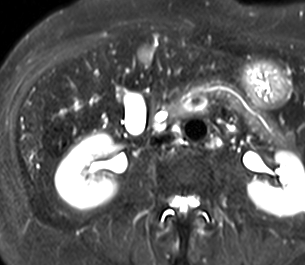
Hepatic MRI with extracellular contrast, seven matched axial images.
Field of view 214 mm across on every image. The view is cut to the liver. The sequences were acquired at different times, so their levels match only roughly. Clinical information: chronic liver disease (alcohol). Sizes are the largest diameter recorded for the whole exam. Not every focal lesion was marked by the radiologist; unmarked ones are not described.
1. T2 fat-sat. A 14 mm segment 4 observation has high signal on T2.
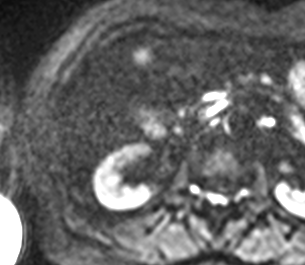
2. Diffusion-weighted, high b-value (b = 800 s/mm²). The observation is much brighter than the liver on high b-value diffusion.
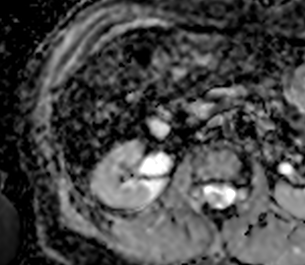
3. Apparent diffusion coefficient map. The observation can be seen on the ADC map.
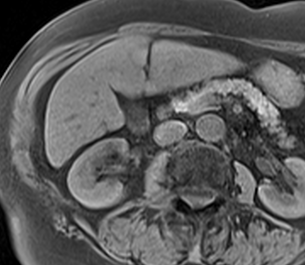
4. Pre-contrast T1 with fat suppression. The observation is mildly hyperintense on pre-contrast T1.
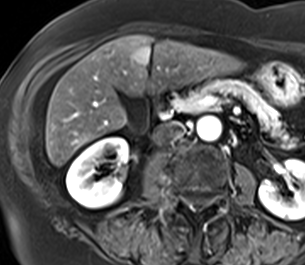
5. T1 fat-sat after contrast, arterial phase. The observation enhances more than the liver in the arterial phase.
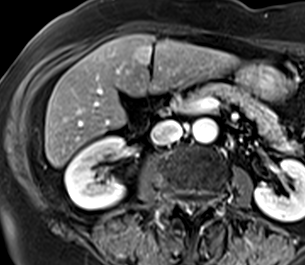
6. Fat-suppressed T1, portal venous phase. The observation is brighter than the liver in the portal venous phase and has an enhancing capsule.
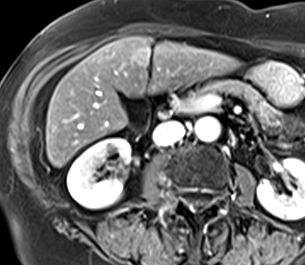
7. Fat-suppressed T1, delayed phase. The observation is brighter than the liver in the delayed phase and is bordered by an enhancing capsule.
Reading: The radiologist also recorded washout, which is hard to see on these images.
IMPRESSION: Observation of 14 mm in segment 4. Major features: arterial phase hyperenhancement, washout and an enhancing capsule. LI-RADS LR-5. Tissue diagnosis: well differentiated HCC.